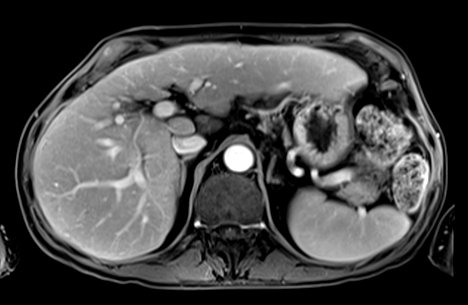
MRI of the liver, axial image.
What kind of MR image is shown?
T1 fat-sat after contrast, delayed phase.
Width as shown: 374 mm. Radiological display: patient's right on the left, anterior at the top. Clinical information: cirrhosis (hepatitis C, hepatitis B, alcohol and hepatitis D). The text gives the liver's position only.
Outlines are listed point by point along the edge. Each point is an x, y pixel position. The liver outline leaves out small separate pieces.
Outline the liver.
Liver outline: (197, 43) (320, 47) (337, 53) (350, 62) (357, 70) (350, 86) (342, 91) (323, 95) (303, 95) (300, 97) (285, 98) (282, 100) (249, 101) (246, 103) (230, 104) (217, 109) (204, 119) (192, 120) (187, 127) (184, 150) (181, 156) (180, 170) (178, 172) (177, 182) (172, 194) (171, 222) (169, 224) (168, 237) (162, 247) (148, 257) (140, 258) (138, 260) (113, 260) (91, 252) (80, 251) (76, 247) (63, 242) (58, 236) (56, 236) (51, 225) (44, 217) (37, 196) (32, 187) (32, 153) (41, 132) (47, 125) (50, 118) (56, 114) (69, 99) (122, 60) (159, 47).